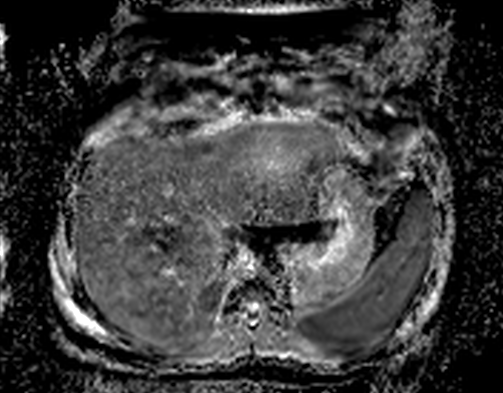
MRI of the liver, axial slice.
Apparent diffusion coefficient map.
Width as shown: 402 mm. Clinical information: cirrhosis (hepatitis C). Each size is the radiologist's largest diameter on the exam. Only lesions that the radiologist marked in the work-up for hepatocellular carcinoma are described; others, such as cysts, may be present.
Reading: 70 mm observation in segment I. It can be seen on the ADC map. It is cut away from its widest part here.
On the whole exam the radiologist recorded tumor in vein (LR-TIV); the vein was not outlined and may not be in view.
Impression: Recorded as hepatocellular carcinoma.